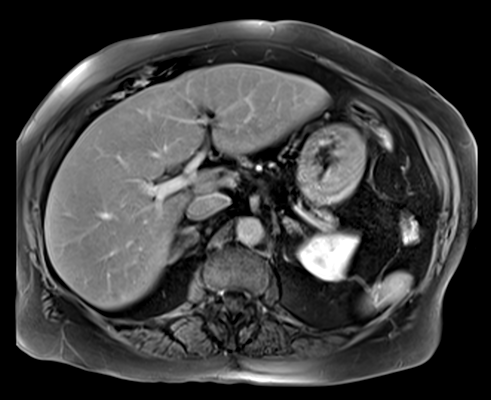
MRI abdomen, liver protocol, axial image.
Fat-suppressed T1, delayed phase.
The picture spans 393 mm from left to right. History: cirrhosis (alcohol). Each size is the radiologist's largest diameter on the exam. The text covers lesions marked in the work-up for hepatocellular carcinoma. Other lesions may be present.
FINDINGS: Nodule of 16 mm in segment 7. It shows subtle washout in the delayed phase and is bordered by an enhancing capsule. This slice passes off its center.
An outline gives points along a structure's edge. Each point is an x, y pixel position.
The outline of the nodule runs through 117,291 121,293 120,300 116,300 113,297 113,293.
Conclusion: On the whole exam it was read as LI-RADS LR-5. HCC by imaging criteria.